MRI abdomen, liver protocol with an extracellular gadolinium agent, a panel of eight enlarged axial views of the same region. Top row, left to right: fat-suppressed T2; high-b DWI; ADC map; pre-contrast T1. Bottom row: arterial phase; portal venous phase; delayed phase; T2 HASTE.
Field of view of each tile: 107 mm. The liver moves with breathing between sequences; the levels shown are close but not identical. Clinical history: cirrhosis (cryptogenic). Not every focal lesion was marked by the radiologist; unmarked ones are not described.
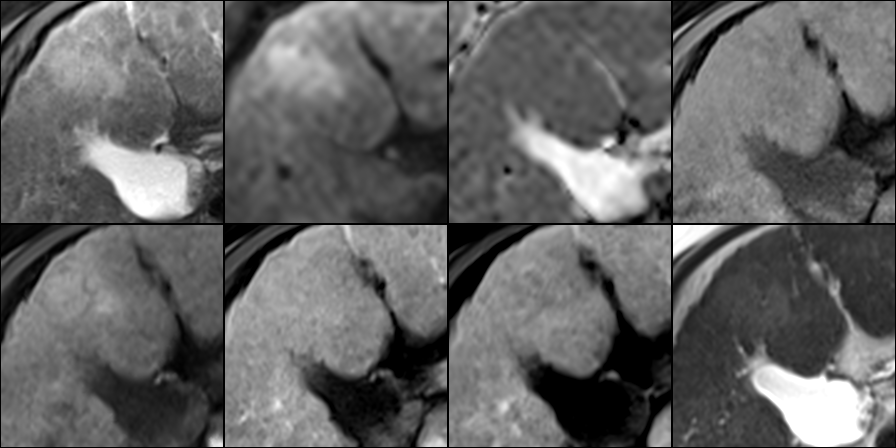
- Findings: There is a lesion of 45 mm in segment IV. It is hyperintense on high b-value diffusion. It shows arterial phase hyperenhancement. It is about isointense to the liver in the portal venous phase and shows no capsule. It shows subtle washout in the delayed phase. It has no correlate on the ADC map or on pre-contrast T1.
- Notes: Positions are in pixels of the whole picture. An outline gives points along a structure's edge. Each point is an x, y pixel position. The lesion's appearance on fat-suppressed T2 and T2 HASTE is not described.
- Position: On the arterial phase tile, the outline of the lesion runs through (66, 275) (98, 278) (110, 291) (114, 301) (113, 313) (106, 315) (103, 312) (86, 312) (71, 315) (63, 312) (47, 284) (54, 278). Outline of the lesion on the delayed phase tile: (507, 263) (520, 265) (523, 268) (538, 268) (556, 291) (556, 301) (538, 314) (518, 314) (505, 309) (492, 288) (492, 274).
- Impression: 45 mm lesion in segment IV. Major features: arterial phase hyperenhancement and washout. LI-RADS LR-5. HCC by imaging criteria.